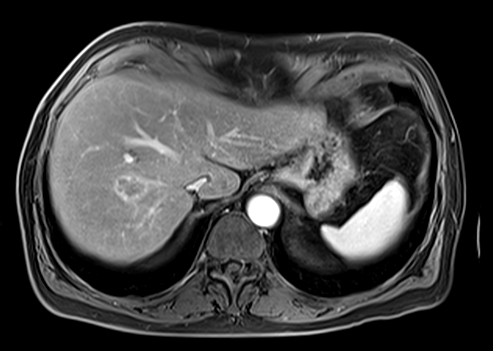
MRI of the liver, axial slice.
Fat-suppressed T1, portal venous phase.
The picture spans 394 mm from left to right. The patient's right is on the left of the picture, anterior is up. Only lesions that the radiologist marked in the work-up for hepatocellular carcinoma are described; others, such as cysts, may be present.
Findings: A 30 mm segment 7 observation is seen. It is partly darker than the liver in the portal venous phase (subtle washout) and is bordered by an enhancing capsule.
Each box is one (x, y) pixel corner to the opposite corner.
The observation lies within (114, 179) to (146, 201).